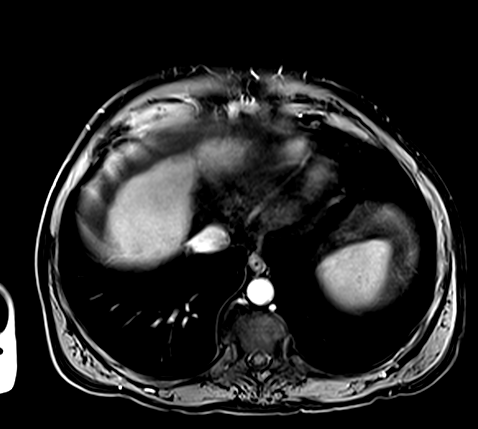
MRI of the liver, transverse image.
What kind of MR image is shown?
T1 fat-sat after contrast, portal venous phase.
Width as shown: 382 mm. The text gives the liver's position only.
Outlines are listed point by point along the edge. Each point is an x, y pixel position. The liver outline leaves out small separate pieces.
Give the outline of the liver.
The outline of the liver runs through (212, 145) (242, 145) (247, 148) (249, 153) (240, 162) (228, 167) (224, 165) (217, 167) (207, 163) (203, 165) (188, 191) (185, 225) (178, 245) (168, 254) (156, 257) (152, 260) (128, 260) (116, 254) (110, 247) (110, 243) (107, 239) (107, 227) (109, 224) (110, 211) (122, 191) (132, 181) (155, 171) (175, 156) (189, 155) (191, 153) (199, 156).